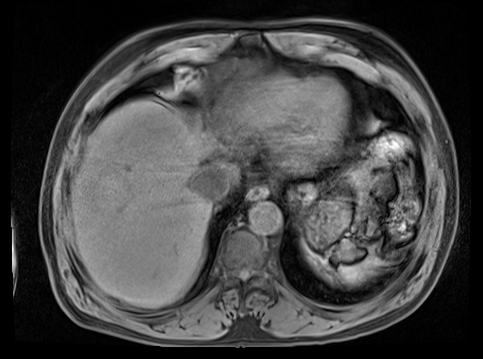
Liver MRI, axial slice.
Pre-contrast T1 with fat suppression.
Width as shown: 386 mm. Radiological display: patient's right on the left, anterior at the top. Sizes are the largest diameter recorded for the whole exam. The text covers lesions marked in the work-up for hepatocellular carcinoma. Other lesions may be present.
Findings: A 37 mm lesion in segment 8 is seen. It has nearly the same signal as the liver on pre-contrast T1.
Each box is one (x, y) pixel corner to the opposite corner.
Bounding box of the lesion: (94, 174) to (126, 208).
Conclusion: On the whole exam it was read as LI-RADS LR-5. Biopsy: moderately differentiated hepatocellular carcinoma.